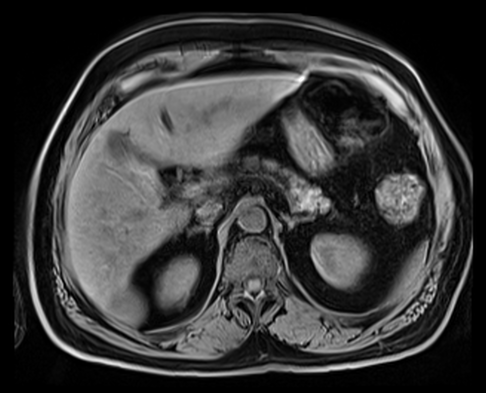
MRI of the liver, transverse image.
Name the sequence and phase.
Unenhanced T1 fat-sat.
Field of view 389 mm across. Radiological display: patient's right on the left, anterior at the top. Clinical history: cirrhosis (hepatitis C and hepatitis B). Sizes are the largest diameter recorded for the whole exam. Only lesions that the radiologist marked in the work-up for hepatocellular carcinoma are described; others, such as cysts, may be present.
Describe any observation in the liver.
50 mm lesion in segments VI and VII. It is hypointense on pre-contrast T1. It is cut away from its widest part here.
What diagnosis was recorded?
On the whole exam it was read as LR-5, definitely HCC. Diagnosed as hepatocellular carcinoma on imaging.